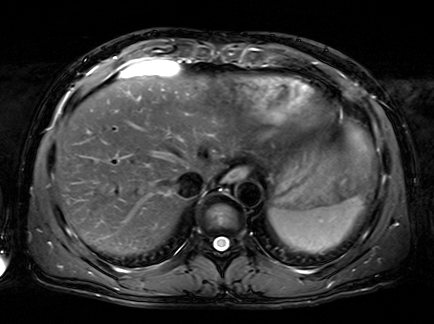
Liver MRI, axial slice.
Fat-suppressed T2.
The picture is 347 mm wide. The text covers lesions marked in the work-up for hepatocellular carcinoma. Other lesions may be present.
Conclusion: No HCC was found on this exam. No cirrhosis was recorded.
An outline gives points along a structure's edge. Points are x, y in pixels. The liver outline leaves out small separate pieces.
The outline of the liver runs through (135, 79) (162, 79) (201, 87) (210, 92) (220, 101) (240, 129) (228, 154) (220, 164) (209, 170) (201, 167) (182, 172) (176, 175) (166, 185) (177, 197) (181, 199) (184, 205) (178, 218) (164, 236) (154, 245) (141, 251) (134, 253) (121, 253) (106, 250) (94, 244) (74, 226) (67, 213) (59, 184) (58, 161) (60, 150) (70, 123) (80, 107) (99, 91) (113, 85).